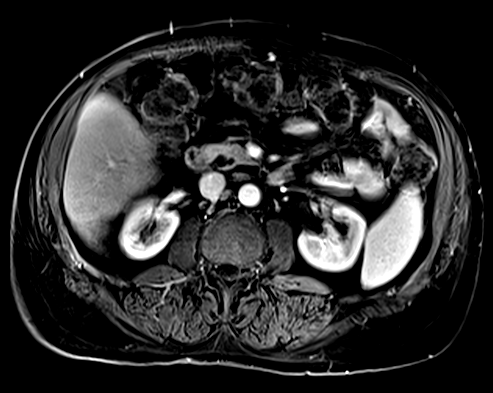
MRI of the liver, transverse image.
T1 fat-sat after contrast, portal venous phase.
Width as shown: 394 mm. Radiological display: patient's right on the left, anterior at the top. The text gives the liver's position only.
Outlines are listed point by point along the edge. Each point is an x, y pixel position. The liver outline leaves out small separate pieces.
The outline of the liver runs through (103, 97) (107, 97) (115, 102) (127, 113) (134, 121) (140, 135) (149, 143) (151, 151) (146, 159) (146, 164) (151, 173) (151, 180) (144, 187) (130, 193) (121, 201) (115, 212) (106, 222) (99, 237) (99, 243) (94, 243) (80, 230) (69, 215) (66, 207) (66, 183) (68, 181) (69, 165) (74, 151) (74, 144) (79, 137) (85, 111) (93, 102).